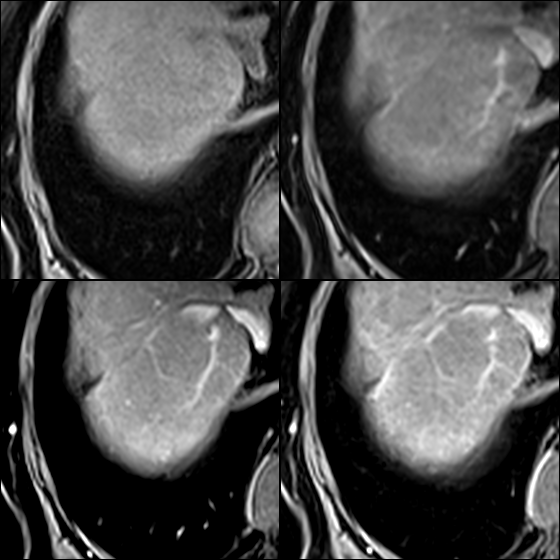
MRI of the liver with an extracellular gadolinium agent, a panel of four enlarged axial views of the same region.
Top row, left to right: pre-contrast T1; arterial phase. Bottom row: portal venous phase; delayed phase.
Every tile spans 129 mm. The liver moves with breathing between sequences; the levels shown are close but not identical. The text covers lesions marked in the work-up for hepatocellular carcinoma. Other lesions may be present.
IMPRESSION: No HCC was found on this exam. Known cirrhosis.